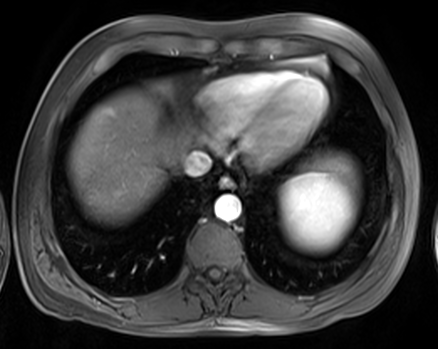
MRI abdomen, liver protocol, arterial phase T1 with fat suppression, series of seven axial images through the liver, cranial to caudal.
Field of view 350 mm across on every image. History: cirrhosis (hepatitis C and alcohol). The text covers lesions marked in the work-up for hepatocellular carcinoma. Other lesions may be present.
1.
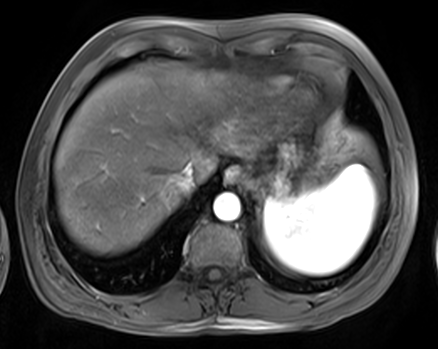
2. A lesion of 32 mm in segment 7 enhances more than the liver in the arterial phase.
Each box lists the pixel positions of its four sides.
Bounding box of the lesion: left=163, top=176, right=194, bottom=209.
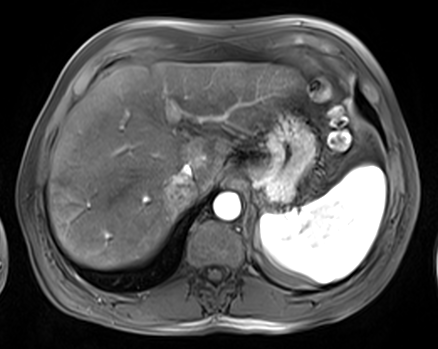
3. The lesion is seen again. Bounding box of the lesion: left=163, top=173, right=197, bottom=210.
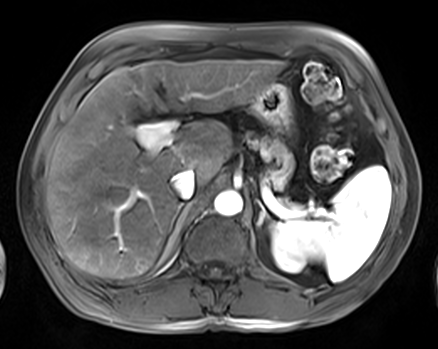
4.
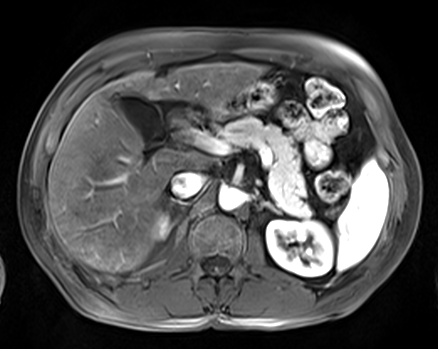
5.
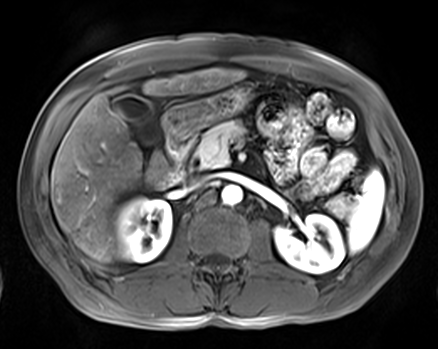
6.
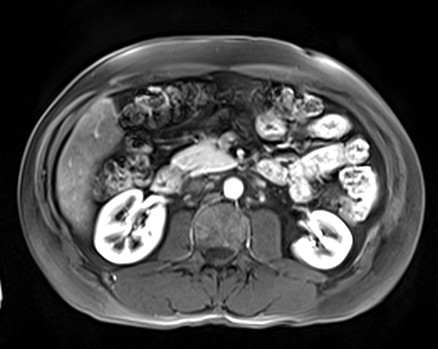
7.
Marked on the whole exam (one): lesion of 32 mm in segment 7, LR-5, biopsy-proven HCC. Single tumor, early stage by the Barcelona criteria. Background liver as recorded for the exam: moderate cirrhotic distortion.